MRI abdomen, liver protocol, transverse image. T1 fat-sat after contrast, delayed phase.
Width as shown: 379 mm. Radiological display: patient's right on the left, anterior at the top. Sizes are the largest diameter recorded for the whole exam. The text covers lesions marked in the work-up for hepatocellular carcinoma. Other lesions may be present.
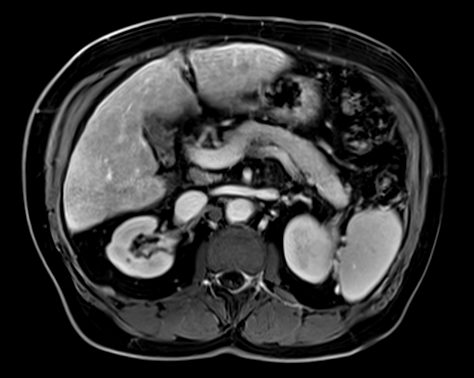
- Findings: 63 mm lesion in segments 5, 6, 7 and 8. It remains hyperintense to the liver in the delayed phase without washout and shows no capsule. This slice passes off its center.
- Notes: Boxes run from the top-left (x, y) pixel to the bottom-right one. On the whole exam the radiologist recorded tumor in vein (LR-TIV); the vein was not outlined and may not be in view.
- Position: Bounding box of the lesion: (65, 154) to (104, 192).